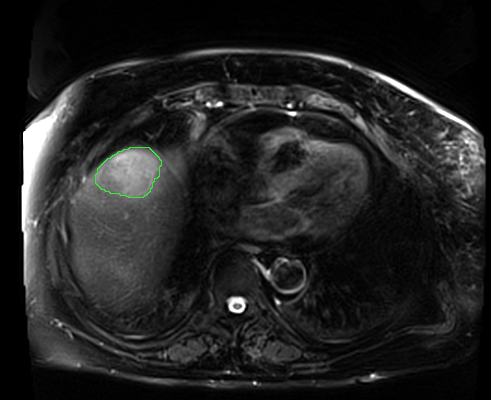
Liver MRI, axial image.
Fat-suppressed T2.
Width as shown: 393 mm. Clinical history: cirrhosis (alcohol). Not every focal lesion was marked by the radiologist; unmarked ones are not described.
Description: A 57 mm segment 8 lesion is seen. It has high signal on T2.
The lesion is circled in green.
Summary: With all sequences, the radiologist's category is LI-RADS category LR-5 (definitely HCC). Diagnosed as hepatocellular carcinoma on imaging.